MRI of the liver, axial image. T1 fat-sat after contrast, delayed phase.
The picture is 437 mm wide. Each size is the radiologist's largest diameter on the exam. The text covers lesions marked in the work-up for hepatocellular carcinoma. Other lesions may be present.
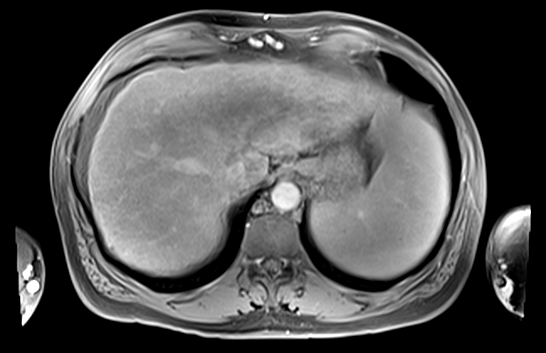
This image shows an 18 mm nodule in segment VII. It is partly darker than the liver in the delayed phase (subtle washout). It is cut away from its widest part here. An enhancing capsule in the delayed phase was recorded for this lesion. On the whole exam it was read as LR-5 (definitely HCC). Diagnosed as hepatocellular carcinoma on imaging.